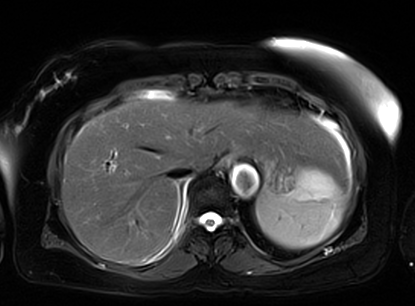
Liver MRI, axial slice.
T2 fat-sat.
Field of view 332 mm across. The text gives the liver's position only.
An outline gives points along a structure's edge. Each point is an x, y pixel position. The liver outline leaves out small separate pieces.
The liver's border passes through (147, 103) (170, 104) (172, 106) (181, 107) (219, 103) (226, 104) (245, 114) (283, 118) (285, 120) (294, 120) (310, 124) (325, 132) (332, 139) (340, 158) (341, 167) (330, 173) (318, 166) (277, 166) (275, 164) (267, 163) (255, 154) (250, 154) (231, 146) (227, 146) (217, 151) (210, 161) (201, 169) (195, 170) (192, 166) (173, 166) (166, 172) (166, 175) (174, 179) (177, 183) (174, 207) (169, 216) (168, 223) (157, 243) (140, 259) (113, 259) (93, 250) (80, 238) (74, 228) (73, 222) (65, 210) (65, 158) (71, 141) (93, 121) (103, 115) (110, 114) (120, 109) (125, 109) (134, 104).